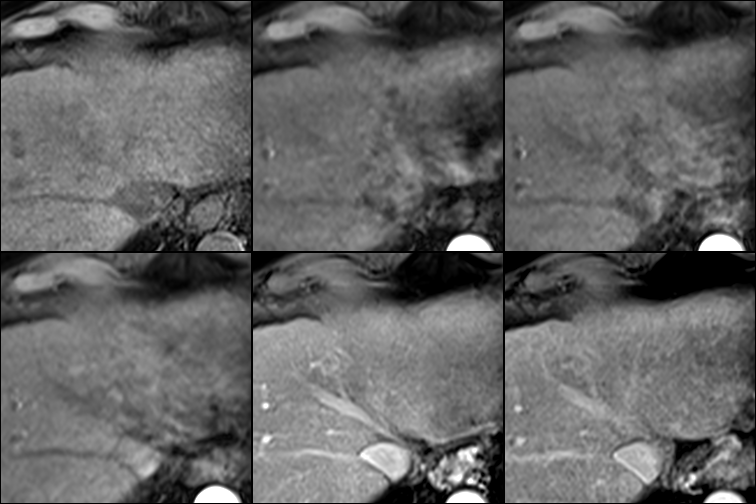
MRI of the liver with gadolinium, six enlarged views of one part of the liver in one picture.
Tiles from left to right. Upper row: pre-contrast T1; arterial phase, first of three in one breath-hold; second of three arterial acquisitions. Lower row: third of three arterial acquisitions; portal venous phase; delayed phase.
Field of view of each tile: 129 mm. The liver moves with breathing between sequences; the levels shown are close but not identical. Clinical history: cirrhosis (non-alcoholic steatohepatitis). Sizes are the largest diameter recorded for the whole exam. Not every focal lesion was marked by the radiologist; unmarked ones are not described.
Description: A nodule of 1.2 cm in segment 4 is seen. It has low signal on pre-contrast T1. It enhances more than the liver in the arterial phase. It is about isointense to the liver in the portal venous phase and has an enhancing capsule. It is partly darker than the liver in the delayed phase (subtle washout).
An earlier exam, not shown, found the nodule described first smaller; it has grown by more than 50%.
Summary: 1.2 cm segment 4 nodule. LR-5 (definitely HCC). Diagnosed as hepatocellular carcinoma on imaging.